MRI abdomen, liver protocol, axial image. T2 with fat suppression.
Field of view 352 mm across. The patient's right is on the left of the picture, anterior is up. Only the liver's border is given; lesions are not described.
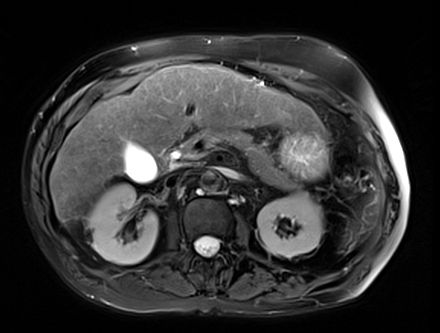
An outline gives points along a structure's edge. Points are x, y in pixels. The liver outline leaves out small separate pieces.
Liver outline: (180, 66) (216, 67) (226, 72) (232, 72) (245, 77) (253, 84) (260, 86) (281, 98) (291, 99) (294, 102) (306, 106) (306, 108) (316, 118) (325, 133) (316, 127) (307, 129) (305, 127) (292, 126) (278, 120) (270, 123) (243, 124) (241, 126) (213, 126) (211, 124) (190, 121) (168, 144) (157, 152) (147, 147) (141, 141) (122, 140) (120, 142) (120, 167) (118, 169) (118, 173) (107, 179) (100, 185) (100, 187) (88, 195) (85, 205) (79, 214) (60, 217) (55, 206) (51, 177) (54, 173) (55, 165) (60, 159) (61, 153) (69, 142) (74, 131) (98, 104) (105, 102) (108, 99) (129, 98) (135, 95) (158, 75) (174, 67).